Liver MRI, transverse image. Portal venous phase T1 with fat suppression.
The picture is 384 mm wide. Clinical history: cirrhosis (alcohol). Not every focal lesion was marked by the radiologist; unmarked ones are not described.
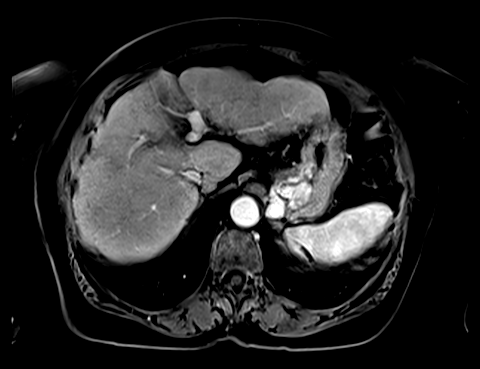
Summary: No hepatocellular carcinoma was diagnosed in this patient.